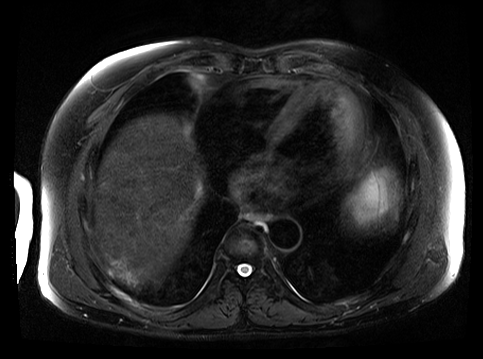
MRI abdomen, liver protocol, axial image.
T2 fat-sat.
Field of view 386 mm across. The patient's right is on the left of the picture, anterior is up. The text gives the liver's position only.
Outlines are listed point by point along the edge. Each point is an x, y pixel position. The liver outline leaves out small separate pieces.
The liver's border passes through 160,114 182,117 187,122 193,137 195,158 203,173 203,196 194,215 187,242 170,263 162,281 155,287 133,286 121,280 112,268 100,240 96,222 96,213 94,210 96,204 97,183 104,156 118,135 137,121.